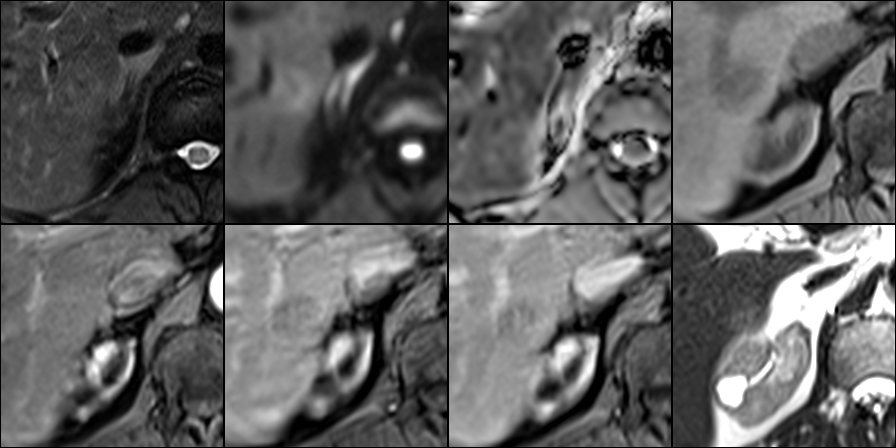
Hepatic MRI with gadolinium, eight enlarged views of one part of the liver in one picture.
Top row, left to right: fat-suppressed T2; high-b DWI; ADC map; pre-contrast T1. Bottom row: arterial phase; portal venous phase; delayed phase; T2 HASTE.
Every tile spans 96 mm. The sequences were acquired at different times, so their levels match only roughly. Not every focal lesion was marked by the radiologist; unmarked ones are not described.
A 30 mm segment 7 mass is seen. It is slightly brighter than the liver on T2. It is mildly hyperintense on high b-value diffusion. It has low signal on pre-contrast T1. It enhances slightly more than the liver in the arterial phase. It shows washout in the portal venous phase. It is darker than the liver in the delayed phase (washout). It has no correlate on the ADC map. These views pass off its widest part.
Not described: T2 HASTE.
Further features on the exam: fat in the lesion. LI-RADS category LR-5 (definitely HCC). Tissue diagnosis: well differentiated HCC.